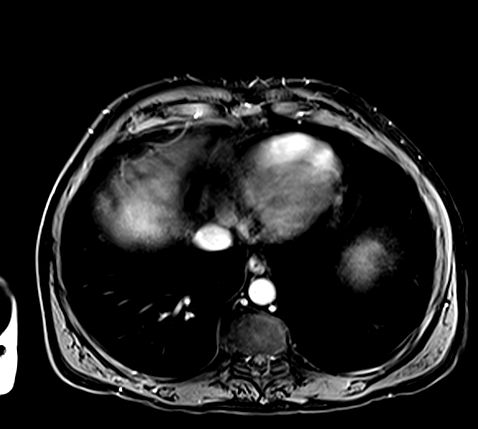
Liver MRI, axial slice.
Portal venous phase T1 with fat suppression.
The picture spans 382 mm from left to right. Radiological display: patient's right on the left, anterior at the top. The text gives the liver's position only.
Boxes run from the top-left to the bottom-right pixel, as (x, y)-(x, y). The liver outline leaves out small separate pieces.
Bounding box of the liver: (122, 181)-(176, 239).